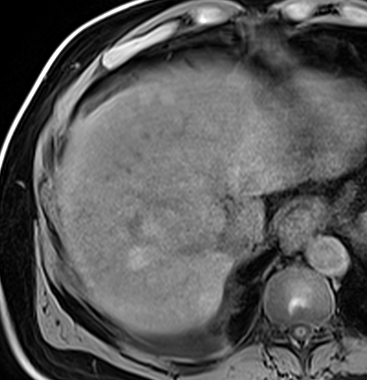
Liver MRI with gadolinium, nine axial images at one level of the liver.
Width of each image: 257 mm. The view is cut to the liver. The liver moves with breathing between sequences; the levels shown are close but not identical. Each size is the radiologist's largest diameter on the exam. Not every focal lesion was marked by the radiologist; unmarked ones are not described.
Image 1 of 9: Fat-suppressed T1 before contrast. A segment 2 observation can be seen on pre-contrast T1.
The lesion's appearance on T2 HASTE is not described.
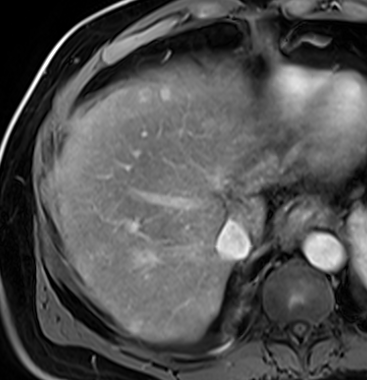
Image 2 of 9: T1 fat-sat after contrast, arterial phase. The observation is hyperenhancing in the arterial phase.
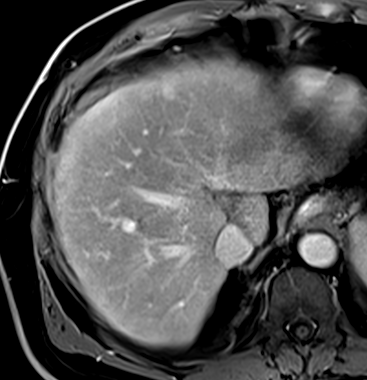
Image 3 of 9: T1 fat-sat after contrast, portal venous phase. The observation stays brighter than the liver in the portal venous phase (no washout) and has no enhancing capsule.
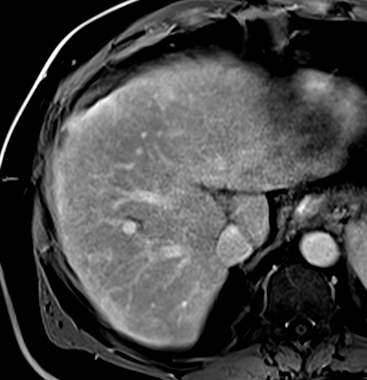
Image 4 of 9: Fat-suppressed T1, delayed phase. The observation stays brighter than the liver in the delayed phase (no washout).
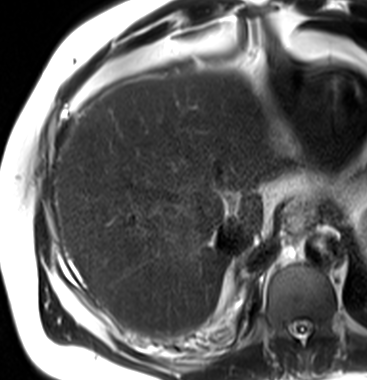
Image 5 of 9: T2 HASTE.
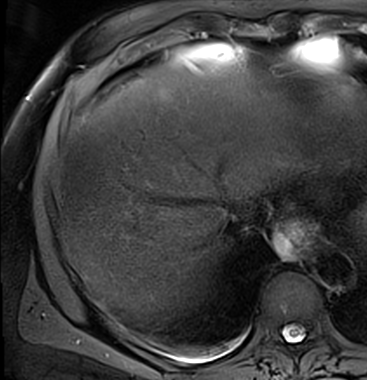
Image 6 of 9: Fat-suppressed T2. The observation has no correlate on T2.
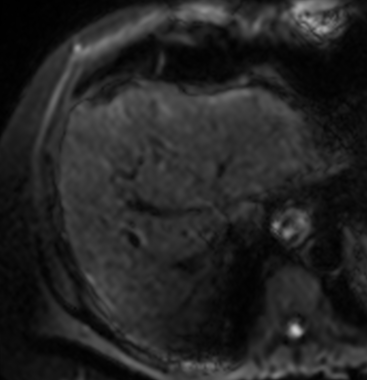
Image 7 of 9: DWI at low b-value (b = 50 s/mm²).
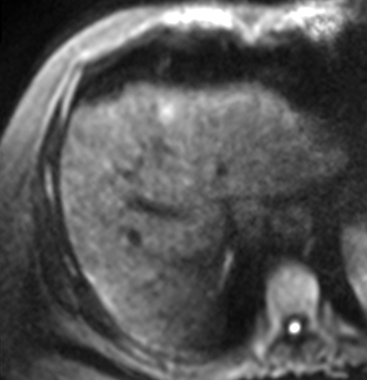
Image 8 of 9: DWI at high b-value (b = 800 s/mm²). The observation is brighter than the liver on high b-value diffusion.
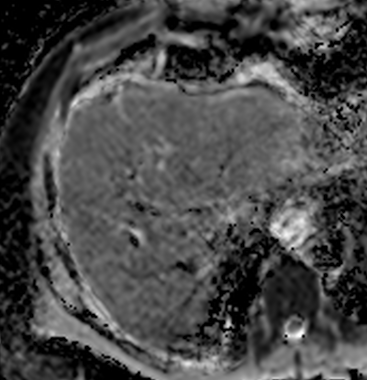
Image 9 of 9: ADC map. The observation is not visible on the ADC map.
FINDINGS: These views pass off its widest part.
Summary: Segment 2 observation. LI-RADS category LR-4 (probably HCC). The major features alone give LR-3; ancillary features allow a step up to LR-4. Recorded as a presumed dysplastic nodule; not diagnosed as HCC.